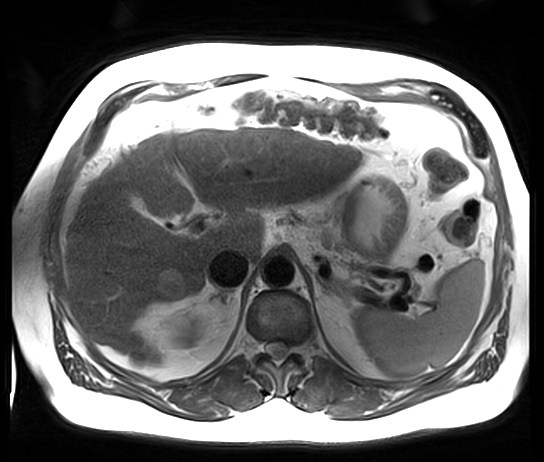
MRI abdomen, liver protocol, axial image.
T2 with incomplete fat suppression.
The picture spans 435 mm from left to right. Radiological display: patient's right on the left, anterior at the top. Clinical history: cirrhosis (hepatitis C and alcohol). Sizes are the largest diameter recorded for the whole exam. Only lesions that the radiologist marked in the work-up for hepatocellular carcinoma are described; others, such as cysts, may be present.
- Findings: There is a 3.2 cm segment 6 observation. It is slightly brighter than the liver on T2.
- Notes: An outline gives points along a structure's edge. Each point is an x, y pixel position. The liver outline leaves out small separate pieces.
Liver outline: 209,128 273,128 330,143 345,143 356,148 360,155 359,160 343,176 316,194 274,206 248,206 248,211 260,219 258,258 248,260 238,250 219,251 208,257 198,291 170,302 149,303 135,320 147,340 160,350 160,357 145,364 135,364 127,354 116,352 108,345 93,340 72,309 66,287 67,250 72,221 93,183 128,153 151,140 159,140 167,147 169,167 191,194 191,200 185,208 155,216 154,221 158,227 178,237 199,237 231,217 227,204 210,203 200,195 185,162 175,150 177,136 193,135.